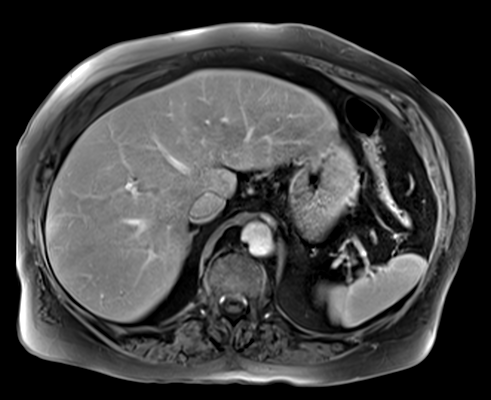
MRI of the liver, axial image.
T1 fat-sat after contrast, delayed phase.
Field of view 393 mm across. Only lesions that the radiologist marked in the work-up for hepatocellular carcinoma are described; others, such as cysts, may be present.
- Findings: This image shows a lesion of 13 mm in segment 8. It shows washout in the delayed phase. This slice passes off its center. An enhancing capsule in the delayed phase was recorded for this lesion.